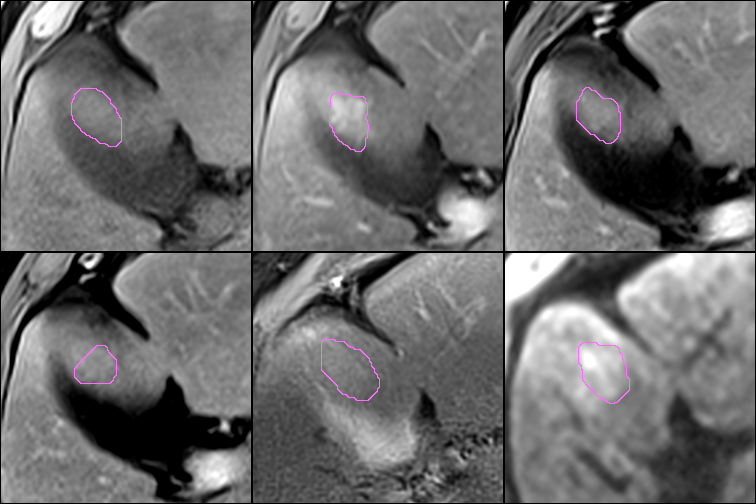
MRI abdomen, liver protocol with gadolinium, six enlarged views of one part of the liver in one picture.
Top row, left to right: pre-contrast T1; arterial phase; portal venous phase. Bottom row: delayed phase; fat-suppressed T2; high-b DWI.
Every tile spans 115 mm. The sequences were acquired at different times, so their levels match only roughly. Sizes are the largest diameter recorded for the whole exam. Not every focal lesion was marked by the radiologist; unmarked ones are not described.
Description: There is a 32 mm mass in segment 4. It is about isointense to the liver on pre-contrast T1. It shows arterial phase hyperenhancement. It remains hyperintense to the liver in the portal venous phase without washout. It is about isointense to the liver in the delayed phase. It is mildly hyperintense on T2. It is mildly hyperintense on high b-value diffusion. An enhancing capsule in the delayed phase was recorded for this lesion. Washout in the delayed phase was recorded for this lesion and is subtle at most on these views.
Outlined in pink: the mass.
Conclusion: Mass of 32 mm in segment 4. LR-5, definitely HCC. Diagnosed as hepatocellular carcinoma on imaging.